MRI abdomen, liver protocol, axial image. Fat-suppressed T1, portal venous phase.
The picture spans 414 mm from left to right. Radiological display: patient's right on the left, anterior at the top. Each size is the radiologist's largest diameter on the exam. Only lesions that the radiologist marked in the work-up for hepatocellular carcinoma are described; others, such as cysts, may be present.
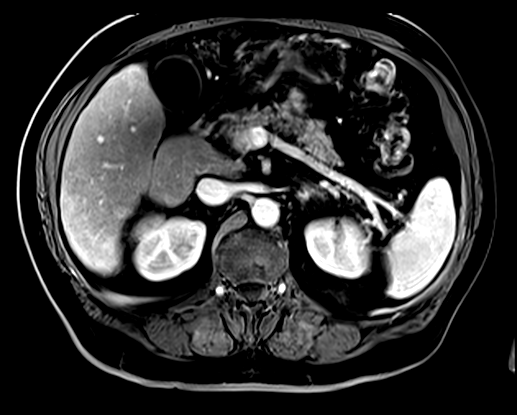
{"findings": "A 1.2 cm observation in segment 6 is seen. It is about isointense to the liver in the portal venous phase and has no enhancing capsule. The radiologist also recorded washout in the portal venous phase, which is at most subtle on this image.",
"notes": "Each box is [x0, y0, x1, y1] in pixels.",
"position": "Bounding box of the observation: [115, 205, 125, 215].", "impression": "On the whole exam it was read as LI-RADS category LR-5 (definitely HCC). HCC by imaging criteria."}